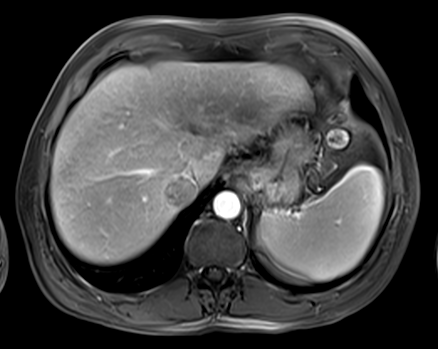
MRI of the liver, axial slice.
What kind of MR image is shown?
T1 fat-sat after contrast, portal venous phase.
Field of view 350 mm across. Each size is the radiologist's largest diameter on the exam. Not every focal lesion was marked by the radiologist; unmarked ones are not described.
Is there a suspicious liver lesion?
This image shows a lesion of 32 mm in segment VII. It is darker than the liver in the portal venous phase (washout). The radiologist also recorded an enhancing capsule in the portal venous phase.
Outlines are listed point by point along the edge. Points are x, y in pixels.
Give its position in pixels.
Outline of the lesion: 176,175 189,175 197,185 197,193 195,197 182,207 173,207 168,205 163,197 163,188 166,182 172,176.
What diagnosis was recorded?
Reading of the full exam: LI-RADS LR-5. Biopsy showed moderately differentiated hepatocellular carcinoma.